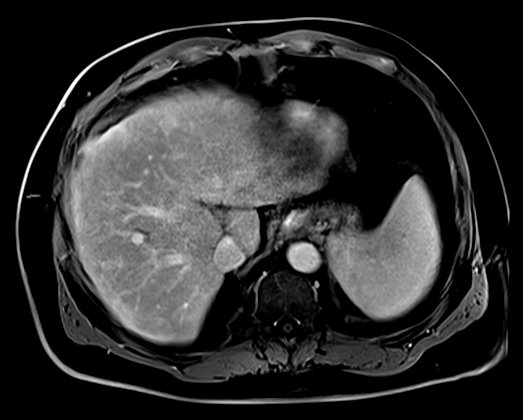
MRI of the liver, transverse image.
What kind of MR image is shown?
Fat-suppressed T1, delayed phase.
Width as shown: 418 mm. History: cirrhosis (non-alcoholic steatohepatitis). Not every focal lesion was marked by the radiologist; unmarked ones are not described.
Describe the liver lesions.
This image shows a lesion in segment II. It stays brighter than the liver in the delayed phase (no washout) and shows no capsule.
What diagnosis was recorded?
On the whole exam it was read as LR-4, probably HCC. Recorded as a presumed dysplastic nodule; not diagnosed as HCC.